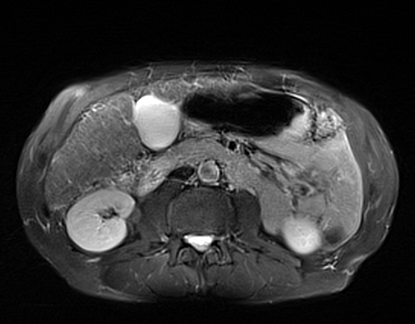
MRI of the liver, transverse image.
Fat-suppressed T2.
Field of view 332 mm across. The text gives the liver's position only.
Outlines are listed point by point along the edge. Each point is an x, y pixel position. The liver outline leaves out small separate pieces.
Liver outline: (197, 79) (234, 80) (236, 82) (246, 83) (253, 88) (234, 96) (227, 97) (210, 96) (204, 93) (194, 92) (184, 99) (170, 99) (166, 96) (161, 96) (154, 90) (150, 90) (143, 96) (140, 96) (137, 99) (132, 99) (129, 103) (128, 119) (139, 139) (139, 149) (134, 157) (111, 174) (94, 180) (88, 180) (65, 203) (52, 207) (48, 205) (48, 166) (60, 146) (73, 132) (79, 120) (90, 109) (105, 100) (120, 97) (146, 86) (173, 82) (175, 80).